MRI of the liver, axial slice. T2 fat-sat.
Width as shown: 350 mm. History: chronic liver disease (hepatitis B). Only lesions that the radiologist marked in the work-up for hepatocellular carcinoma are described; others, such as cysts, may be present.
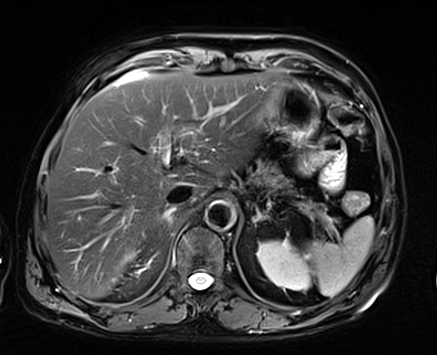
- Impression: No HCC was found on this exam.
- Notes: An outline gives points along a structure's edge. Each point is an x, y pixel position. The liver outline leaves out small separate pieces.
The outline of the liver runs through (272, 74) (286, 74) (286, 76) (276, 82) (269, 91) (260, 112) (251, 149) (240, 164) (228, 172) (208, 169) (203, 164) (182, 155) (167, 157) (161, 152) (147, 148) (135, 141) (130, 141) (127, 144) (135, 155) (148, 156) (158, 170) (186, 168) (210, 177) (214, 184) (197, 196) (192, 186) (176, 186) (166, 197) (126, 262) (115, 276) (104, 285) (92, 291) (82, 291) (69, 283) (52, 260) (48, 245) (48, 229) (58, 166) (71, 133) (80, 118) (110, 91) (132, 83) (157, 82) (176, 78) (222, 80) (225, 78).